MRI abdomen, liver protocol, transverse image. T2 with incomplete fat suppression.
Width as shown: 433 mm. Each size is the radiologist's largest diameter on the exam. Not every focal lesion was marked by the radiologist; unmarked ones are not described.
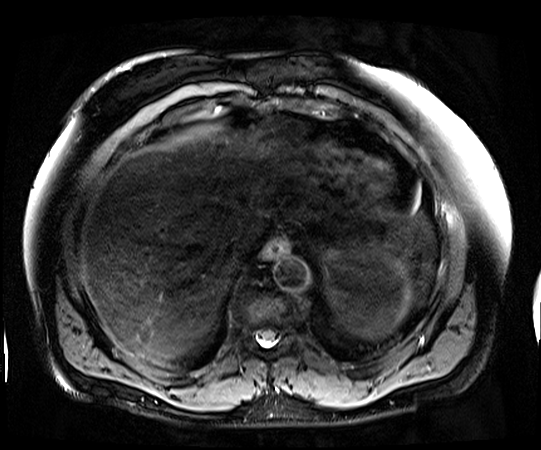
No hepatocellular carcinoma was diagnosed in this patient. Known cirrhosis.